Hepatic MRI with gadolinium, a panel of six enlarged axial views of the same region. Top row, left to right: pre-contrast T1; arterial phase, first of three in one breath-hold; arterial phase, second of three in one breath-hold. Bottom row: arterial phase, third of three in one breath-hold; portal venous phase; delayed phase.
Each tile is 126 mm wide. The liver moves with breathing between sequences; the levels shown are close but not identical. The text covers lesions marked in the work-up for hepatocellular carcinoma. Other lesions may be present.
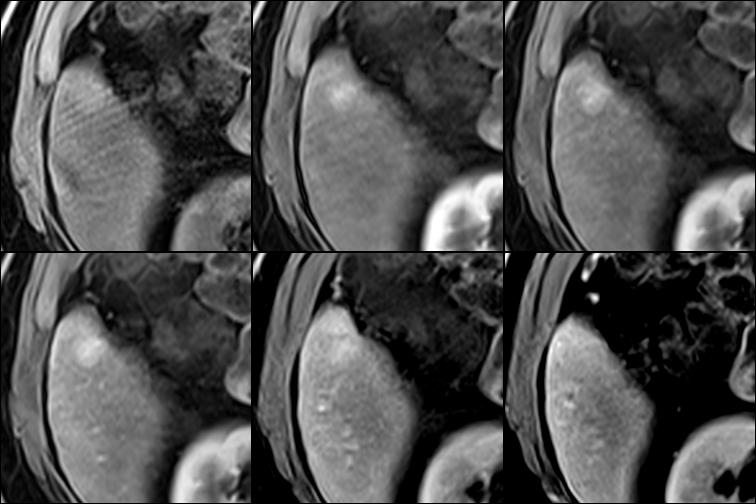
Findings: A nodule of 1.8 cm in segment V is seen. It can be seen on pre-contrast T1. It enhances more than the liver in the arterial phase. It remains hyperintense to the liver in the portal venous phase without washout and has no enhancing capsule. It shows no washout in the delayed phase.
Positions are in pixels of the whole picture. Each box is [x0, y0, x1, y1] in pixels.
Position of the nodule on the pre-contrast T1 tile: [75, 87, 102, 114]. Position of the nodule on the delayed phase tile: [583, 342, 602, 363].
Impression: Nodule of 1.8 cm in segment V. LI-RADS category LR-4 (probably HCC). The major features alone give LR-3; ancillary features allow a step up to LR-4. The radiologist's working diagnosis was a dysplastic nodule.